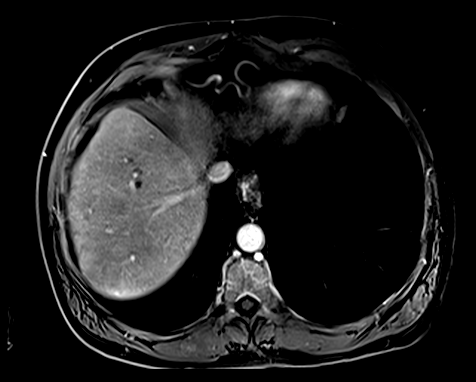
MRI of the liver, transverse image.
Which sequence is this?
Fat-suppressed T1, portal venous phase.
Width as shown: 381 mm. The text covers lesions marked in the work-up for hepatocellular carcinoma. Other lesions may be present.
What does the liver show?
A lesion of 13 mm in segment VII is seen. It does not wash out in the portal venous phase and shows no capsule.
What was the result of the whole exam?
With all sequences, the radiologist's category is LR-2 (probably benign). Recorded as a hemangioma.